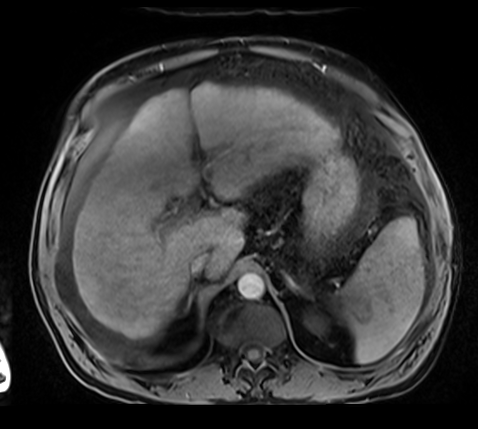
Hepatic MRI, axial image.
Fat-suppressed T1, arterial phase.
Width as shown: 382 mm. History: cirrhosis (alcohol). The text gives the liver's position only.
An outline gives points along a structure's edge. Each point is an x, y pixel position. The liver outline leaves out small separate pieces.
The outline of the liver runs through 204,86 280,94 327,122 335,132 335,142 320,151 276,164 246,180 231,192 219,193 216,187 217,156 205,143 199,125 193,121 186,138 191,185 184,191 169,194 152,218 152,233 158,243 166,245 198,223 223,216 237,224 237,245 222,269 214,275 210,274 210,268 218,252 217,245 208,242 193,254 188,260 188,276 184,288 151,327 144,331 133,331 113,325 90,308 79,283 75,257 76,238 88,200 121,142 150,103 157,98 180,93 184,97 187,111 191,113 194,94.